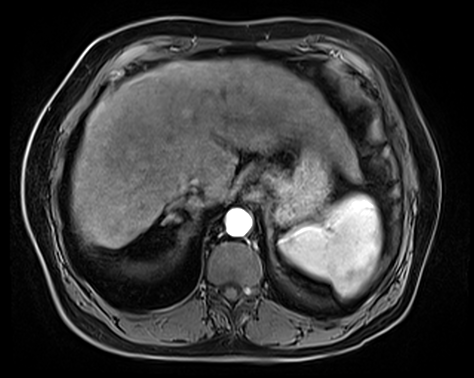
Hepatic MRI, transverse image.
Fat-suppressed T1, arterial phase.
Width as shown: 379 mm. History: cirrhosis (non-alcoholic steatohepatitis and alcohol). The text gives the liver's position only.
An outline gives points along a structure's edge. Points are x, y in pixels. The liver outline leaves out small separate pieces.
Liver outline: 214,65 245,65 248,67 270,68 282,72 300,83 319,101 340,129 352,156 353,172 356,178 345,175 338,163 325,149 304,138 287,137 268,149 254,149 234,143 235,153 230,172 223,190 216,198 210,200 207,196 206,187 200,181 189,178 183,181 177,187 175,193 160,205 146,227 138,230 120,244 111,244 100,239 87,226 78,203 78,193 90,141 106,107 114,96 122,90 153,75 175,71 182,67 211,67.